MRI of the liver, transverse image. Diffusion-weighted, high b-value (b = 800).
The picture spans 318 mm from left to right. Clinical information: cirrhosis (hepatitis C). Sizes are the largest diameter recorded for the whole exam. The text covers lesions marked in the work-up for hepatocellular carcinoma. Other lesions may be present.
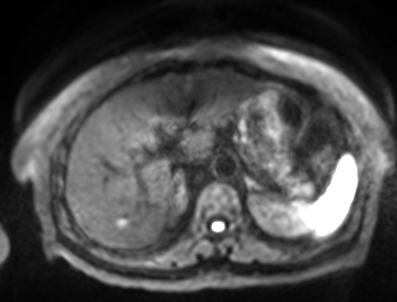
An observation of 14 mm in segment VI is seen. It is brighter than the liver on high b-value diffusion. It is cut away from its widest part here.
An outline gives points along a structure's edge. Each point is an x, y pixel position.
Outline of the observation: (119, 219) (127, 219) (128, 221) (123, 226) (123, 228) (117, 224). With all sequences, the radiologist's category is LR-M (probably or definitely malignant, not specific for HCC). Biopsy showed moderately differentiated hepatocellular carcinoma.